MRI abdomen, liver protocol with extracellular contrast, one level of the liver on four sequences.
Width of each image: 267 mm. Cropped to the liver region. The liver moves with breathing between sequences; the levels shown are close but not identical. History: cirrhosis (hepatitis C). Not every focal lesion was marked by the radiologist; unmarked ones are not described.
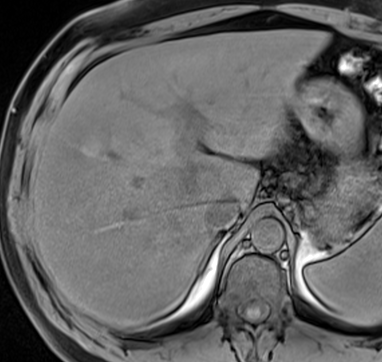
Image 1: Unenhanced T1 fat-sat. A 7.0 cm segment 1 lesion has low signal on pre-contrast T1.
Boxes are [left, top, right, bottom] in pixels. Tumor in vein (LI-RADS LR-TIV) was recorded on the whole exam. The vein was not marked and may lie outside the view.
Bounding box of the lesion in segment 1: [158, 159, 249, 195].
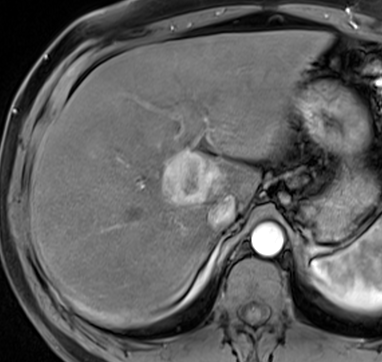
Image 2: T1 fat-sat after contrast, arterial phase. The lesion in segment 1 is hyperenhancing in the arterial phase.
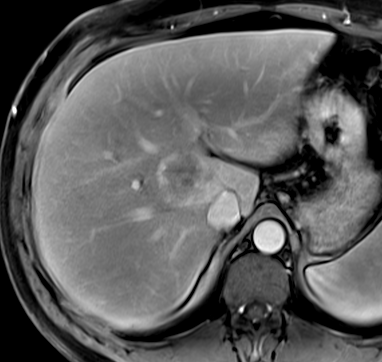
Image 3: Portal venous phase T1 with fat suppression. The lesion in segment 1 is darker than the liver in the portal venous phase (washout) and is bordered by an enhancing capsule. Position of the lesion in segment 1: [158, 155, 221, 206].
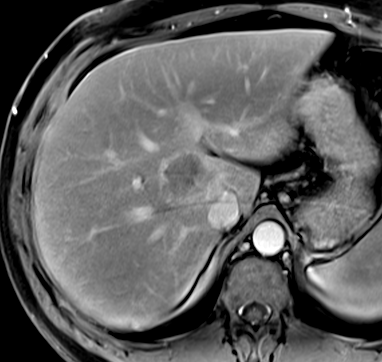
Image 4: Fat-suppressed T1, delayed phase. The lesion in segment 1 shows washout in the delayed phase and has an enhancing capsule. Position of the lesion in segment 1: [162, 152, 232, 205].
- Impression: Lesion of 7.0 cm in segment 1. Also recorded: mosaic architecture. Recorded as hepatocellular carcinoma. Another marked finding is a lesion of 2.2 cm in segment 8 (LR-3, biopsy-proven dysplastic nodule).